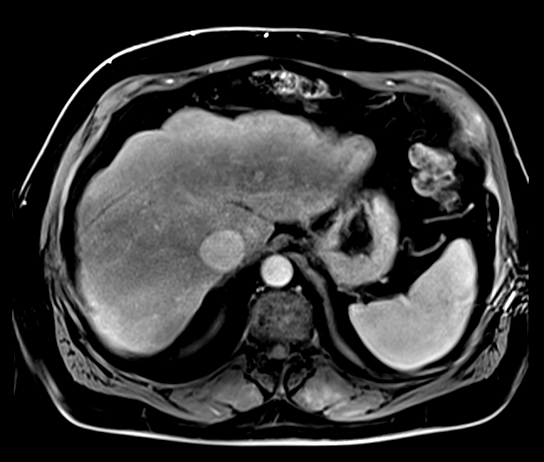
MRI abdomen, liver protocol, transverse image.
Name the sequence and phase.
Fat-suppressed T1, portal venous phase.
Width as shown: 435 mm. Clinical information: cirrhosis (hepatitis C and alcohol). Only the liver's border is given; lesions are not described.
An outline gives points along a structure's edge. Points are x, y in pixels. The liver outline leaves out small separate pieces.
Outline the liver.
The liver's border passes through 185,111 208,114 222,121 237,121 254,114 274,114 283,118 296,119 306,123 318,136 328,141 343,141 346,139 366,141 370,145 370,160 356,177 336,192 319,211 306,219 271,219 247,204 234,201 234,205 239,210 266,222 271,225 273,230 254,249 247,248 243,233 236,226 230,224 220,224 205,233 197,242 195,258 204,269 215,277 214,282 202,294 185,323 173,335 160,345 152,348 141,348 123,340 112,338 97,321 94,304 82,277 79,217 87,189 117,162 126,146 132,140 144,134 160,133 171,118.